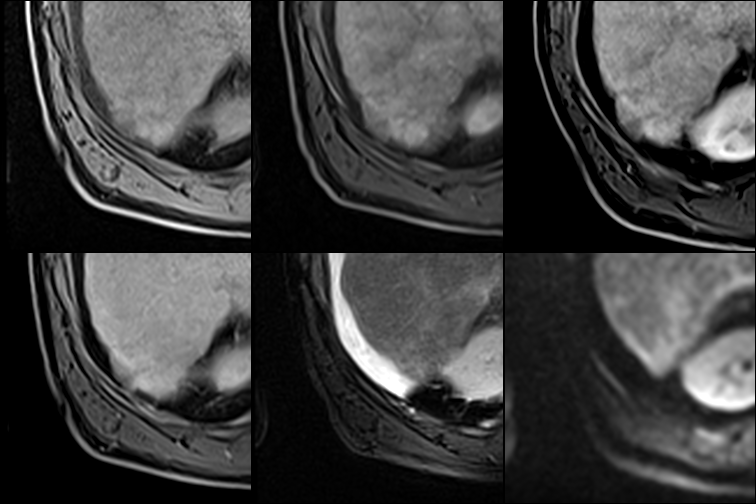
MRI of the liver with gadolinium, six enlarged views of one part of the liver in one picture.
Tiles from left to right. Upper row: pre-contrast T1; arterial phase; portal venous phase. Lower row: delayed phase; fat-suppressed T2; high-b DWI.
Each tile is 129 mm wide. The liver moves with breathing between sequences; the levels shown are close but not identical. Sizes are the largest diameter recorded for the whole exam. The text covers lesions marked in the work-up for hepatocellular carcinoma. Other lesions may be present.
- Findings: A lesion of 16 mm in segment VII is seen. It is mildly hyperintense on pre-contrast T1. It is hyperintense in the arterial phase. It remains hyperintense to the liver in the portal venous phase without washout and shows no capsule. It cannot be told from the liver in the delayed phase or on high b-value diffusion.
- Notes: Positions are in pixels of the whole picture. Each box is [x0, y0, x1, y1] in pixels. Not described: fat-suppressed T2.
- Position: Position of the lesion on the arterial phase tile: [403, 122, 428, 148].
- Impression: 16 mm lesion in segment VII. LI-RADS category LR-3 (intermediate probability of malignancy). Recorded as a presumed dysplastic nodule; not diagnosed as HCC.